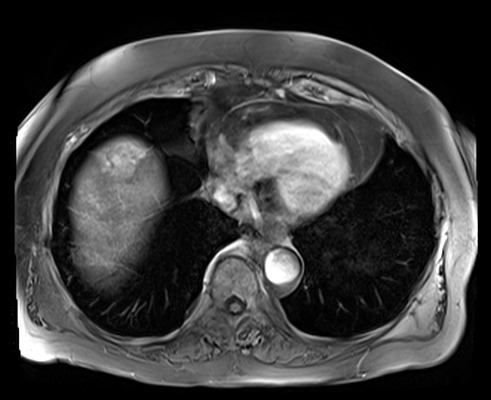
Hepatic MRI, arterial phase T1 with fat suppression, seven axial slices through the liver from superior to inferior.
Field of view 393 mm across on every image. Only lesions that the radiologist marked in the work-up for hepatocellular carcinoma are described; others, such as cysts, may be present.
(1/7) A 57 mm lesion in segment VIII enhances more than the liver in the arterial phase.
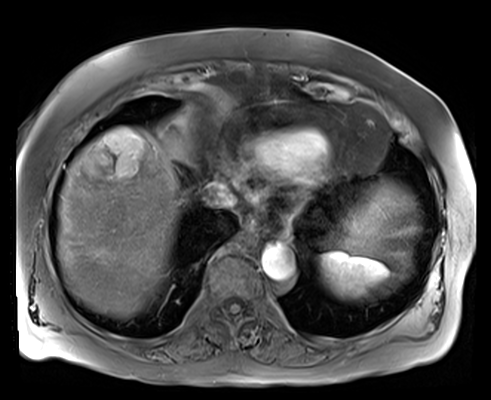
(2/7) The 57 mm lesion in segment VIII is seen again.
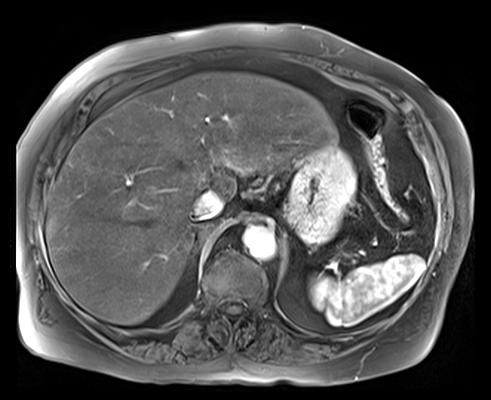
(3/7) A 12 mm segment VI lesion has nearly the same signal as the liver in the arterial phase.
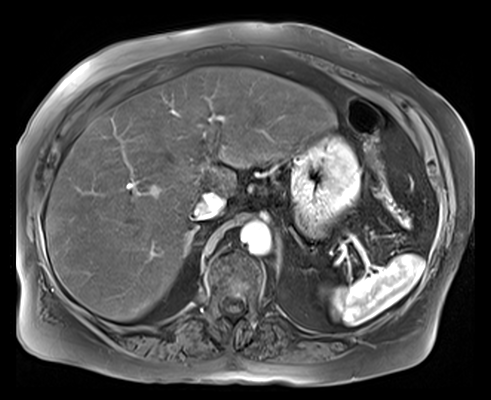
(4/7) A lesion of 13 mm in segment VIII shows arterial phase hyperenhancement.
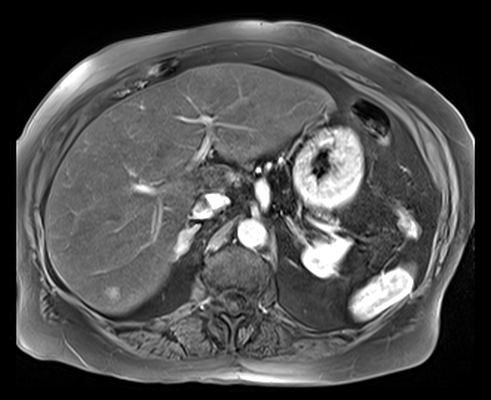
(5/7) A 16 mm lesion in segment VII is hyperenhancing in the arterial phase.
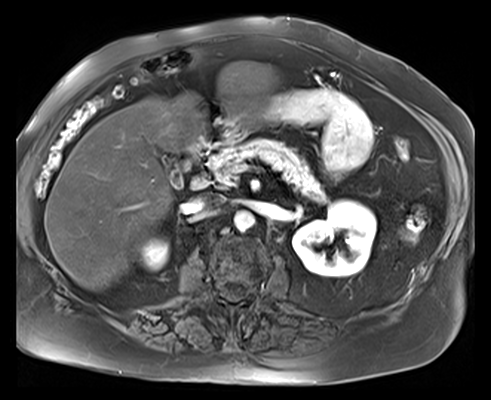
(6/7)
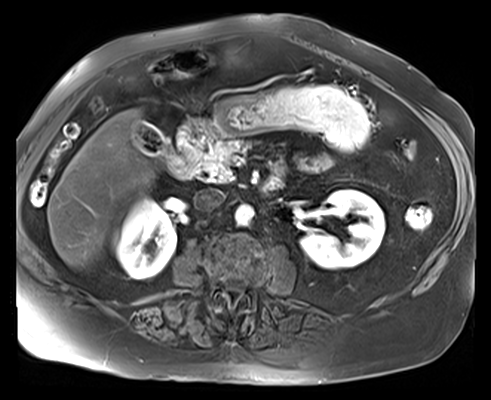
(7/7)
Impression: Four lesions marked on this exam: 12 mm segment VI lesion, LR-5, HCC by imaging; 13 mm segment VIII lesion, LR-5, HCC by imaging; lesion of 16 mm in segment VII, LR-5, HCC by imaging; 57 mm lesion in segment VIII, LR-5, HCC by imaging. Recorded pattern: multiple tumors; Barcelona criteria: beyond early stage. Background: cirrhosis. The radiologist recorded mild cirrhotic distortion.